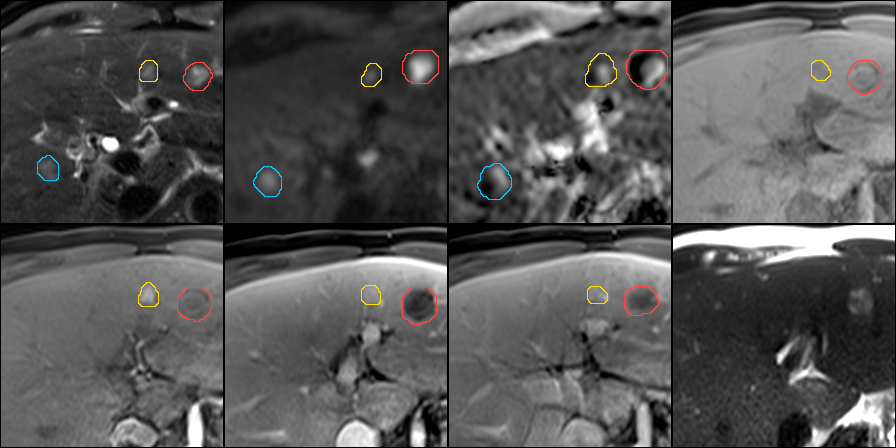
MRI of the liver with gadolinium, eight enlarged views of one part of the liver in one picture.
Top row, left to right: fat-suppressed T2; high-b DWI; ADC map; pre-contrast T1. Bottom row: arterial phase; portal venous phase; delayed phase; T2 HASTE.
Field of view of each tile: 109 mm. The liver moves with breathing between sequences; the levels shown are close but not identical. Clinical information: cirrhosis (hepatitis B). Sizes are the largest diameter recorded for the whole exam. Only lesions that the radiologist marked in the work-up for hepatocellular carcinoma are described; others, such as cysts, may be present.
{"findings": "There is a lesion of 12 mm in segment II. It has high signal on T2. It has high signal on high b-value diffusion. It is visible on the ADC map. It is darker than the liver on pre-contrast T1. It shows arterial phase hyperenhancement. It is about isointense to the liver in the portal venous phase and shows no capsule. It has nearly the same signal as the liver in the delayed phase. Washout was recorded for this lesion and is subtle at most on these views.",
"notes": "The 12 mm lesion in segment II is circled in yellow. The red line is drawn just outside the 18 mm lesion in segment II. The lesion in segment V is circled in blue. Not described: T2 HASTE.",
"impression": "12 mm segment II lesion. LR-5 (definitely HCC). Diagnosed as hepatocellular carcinoma on imaging. Also in view: a lesion of 18 mm in segment II (LR-5, HCC by imaging). Another marked finding is a 14 mm segment V lesion (LR-5, HCC by imaging)."}